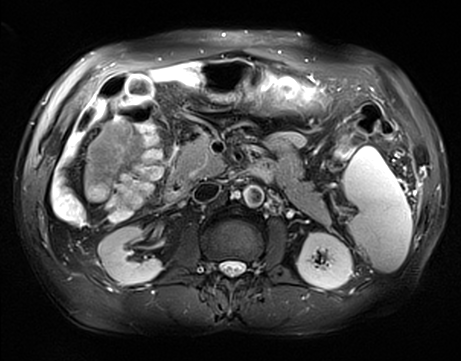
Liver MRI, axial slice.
T2 with fat suppression.
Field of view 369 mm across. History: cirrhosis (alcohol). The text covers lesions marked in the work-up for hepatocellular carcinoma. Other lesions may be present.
23 mm segment 6 observation. It is hyperintense on T2.
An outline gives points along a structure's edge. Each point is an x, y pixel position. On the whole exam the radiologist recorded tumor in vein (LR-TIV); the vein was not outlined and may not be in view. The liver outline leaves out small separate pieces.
Recorded as hepatocellular carcinoma.
The outline of the liver runs through 112,121 117,123 126,123 135,129 139,134 140,148 117,172 110,185 108,194 99,201 90,200 86,196 89,155 94,145 94,141 103,133.